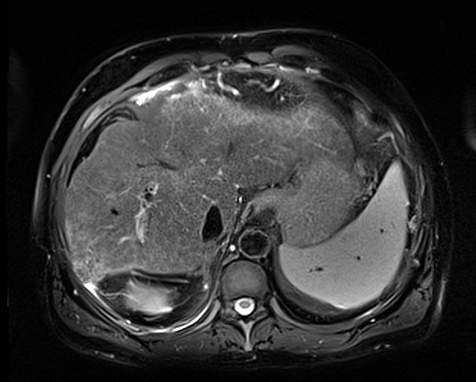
MRI abdomen, liver protocol, axial slice.
T2 with fat suppression.
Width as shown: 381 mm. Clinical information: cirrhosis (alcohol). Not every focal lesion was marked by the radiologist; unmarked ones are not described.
Findings: This image shows a lesion of 2.8 cm in segment 8. It has nearly the same signal as the liver on T2. It is cut away from its widest part here.
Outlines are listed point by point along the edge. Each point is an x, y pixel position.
Outline of the lesion: (115, 156) (120, 156) (125, 159) (128, 164) (128, 170) (120, 173) (108, 172) (106, 169) (106, 164).
Summary: Reading of the full exam: LI-RADS LR-5. Diagnosed as hepatocellular carcinoma on imaging.